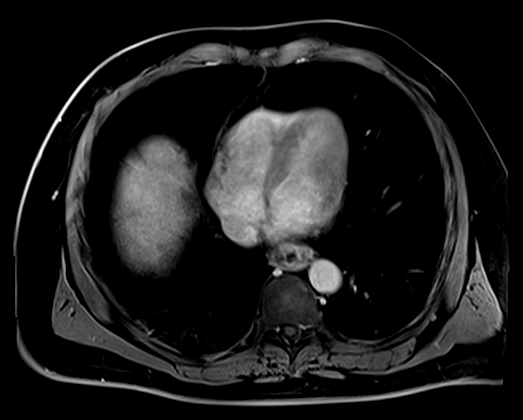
MRI abdomen, liver protocol, transverse image.
Portal venous phase T1 with fat suppression.
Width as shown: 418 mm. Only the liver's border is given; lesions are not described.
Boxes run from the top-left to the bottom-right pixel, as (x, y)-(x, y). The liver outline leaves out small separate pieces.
Bounding box of the liver: (114, 138)-(198, 275).